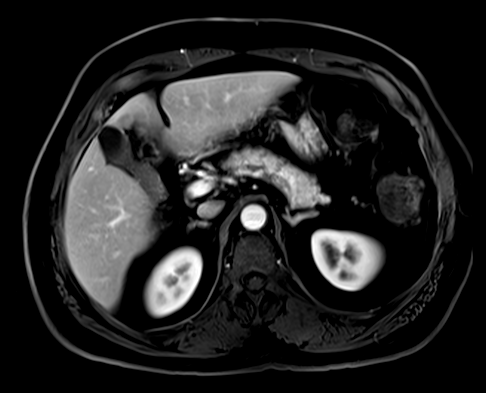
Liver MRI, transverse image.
T1 fat-sat after contrast, portal venous phase.
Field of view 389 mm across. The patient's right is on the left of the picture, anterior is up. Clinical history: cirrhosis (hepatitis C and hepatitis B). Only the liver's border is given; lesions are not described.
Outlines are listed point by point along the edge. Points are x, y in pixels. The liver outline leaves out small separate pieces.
The outline of the liver runs through (93, 140) (100, 156) (101, 163) (108, 169) (128, 178) (138, 188) (148, 206) (153, 223) (153, 240) (150, 245) (130, 257) (122, 271) (119, 286) (117, 288) (116, 303) (113, 309) (101, 305) (90, 294) (78, 276) (77, 270) (75, 269) (69, 254) (68, 235) (66, 233) (71, 182). A separate part of the liver in this plane: (235, 73) (278, 73) (288, 74) (295, 79) (291, 82) (279, 85) (237, 118) (233, 119) (221, 129) (213, 131) (196, 146) (187, 150) (169, 149) (163, 146) (145, 128) (136, 122) (127, 122) (125, 125) (113, 125) (108, 122) (129, 99) (136, 95) (144, 95) (153, 107) (160, 126) (166, 130) (169, 128) (170, 122) (166, 110) (160, 101) (160, 93) (166, 86) (172, 83) (193, 80) (196, 78) (214, 77).